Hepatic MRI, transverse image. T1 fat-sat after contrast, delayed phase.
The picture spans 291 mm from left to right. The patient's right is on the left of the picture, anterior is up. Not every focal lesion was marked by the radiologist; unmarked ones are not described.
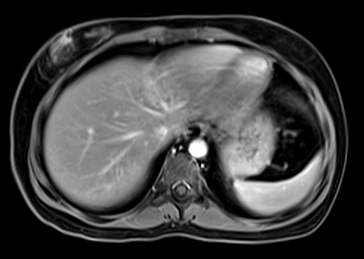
Summary: No HCC was found on this exam. Chronic liver disease without cirrhosis.